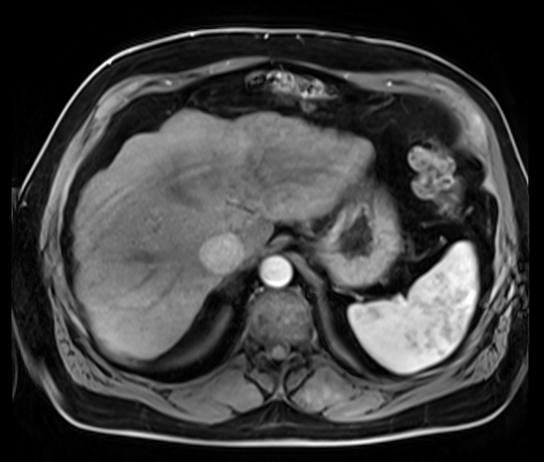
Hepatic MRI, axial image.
T1 fat-sat after contrast, arterial phase.
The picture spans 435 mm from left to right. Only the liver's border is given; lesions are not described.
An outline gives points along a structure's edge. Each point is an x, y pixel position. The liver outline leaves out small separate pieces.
Liver outline: 188,113 202,115 223,124 239,124 264,117 299,123 336,140 361,142 368,149 368,155 360,168 334,192 324,208 314,215 276,218 253,204 237,200 225,200 225,205 230,209 245,213 265,223 269,227 268,231 249,251 239,231 220,229 211,232 197,246 194,256 198,266 204,272 219,277 217,283 201,297 186,326 171,342 156,352 147,355 136,355 126,351 104,335 94,318 83,288 81,279 83,263 81,208 83,198 91,184 112,169 129,145 140,139 150,139 161,135 176,120.